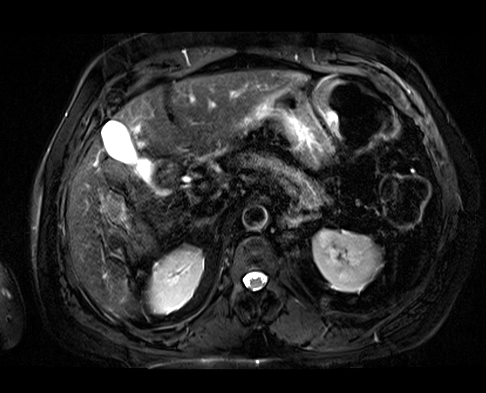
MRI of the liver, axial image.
Fat-suppressed T2.
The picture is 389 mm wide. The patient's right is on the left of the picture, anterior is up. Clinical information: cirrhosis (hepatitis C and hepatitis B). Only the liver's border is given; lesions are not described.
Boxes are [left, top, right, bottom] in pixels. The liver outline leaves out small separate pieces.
Bounding box of the liver: [69, 136, 180, 314]. A separate part of the liver in this plane: [112, 72, 298, 187].